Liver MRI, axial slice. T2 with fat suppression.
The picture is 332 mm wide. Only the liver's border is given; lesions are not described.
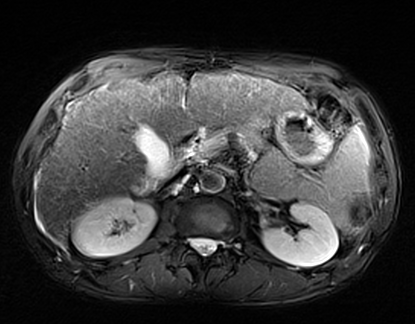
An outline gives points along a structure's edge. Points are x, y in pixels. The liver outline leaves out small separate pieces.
The outline of the liver runs through (200, 73) (234, 74) (275, 83) (302, 96) (308, 102) (308, 106) (280, 111) (260, 122) (196, 126) (182, 133) (174, 143) (151, 122) (143, 122) (131, 135) (131, 145) (143, 160) (143, 172) (139, 179) (128, 189) (91, 198) (75, 213) (62, 235) (55, 235) (44, 221) (39, 208) (39, 190) (62, 128) (82, 102) (96, 92) (107, 89) (116, 83) (136, 82) (143, 85) (152, 85) (161, 77) (169, 76) (176, 77) (181, 83) (183, 87) (183, 108) (186, 110) (191, 81) (196, 74).